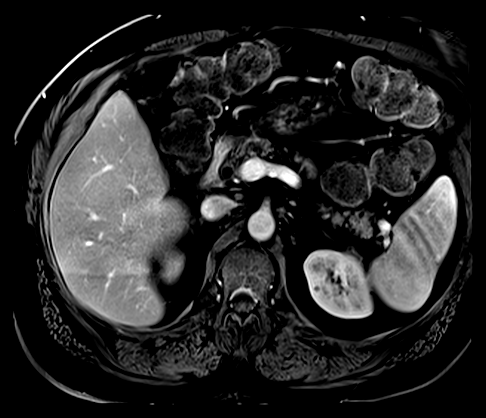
MRI of the liver, transverse image.
Fat-suppressed T1, portal venous phase.
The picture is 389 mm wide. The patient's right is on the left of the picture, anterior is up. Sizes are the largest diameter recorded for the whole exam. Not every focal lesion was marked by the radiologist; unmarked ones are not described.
Impression: No hepatocellular carcinoma was diagnosed in this patient. No cirrhosis was recorded.
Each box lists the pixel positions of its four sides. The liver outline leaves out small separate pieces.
The liver lies within left=53, top=92, right=186, bottom=322.